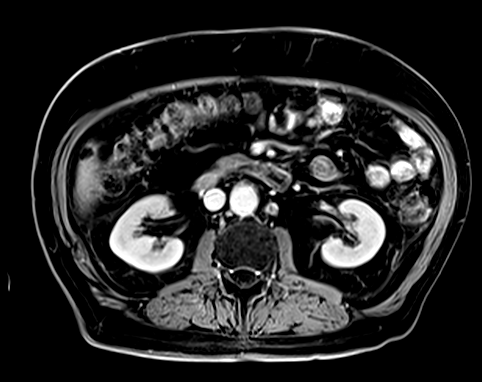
MRI abdomen, liver protocol, transverse image.
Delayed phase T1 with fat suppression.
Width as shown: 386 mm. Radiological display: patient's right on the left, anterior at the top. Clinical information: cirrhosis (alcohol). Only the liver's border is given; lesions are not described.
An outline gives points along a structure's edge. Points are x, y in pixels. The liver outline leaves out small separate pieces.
The outline of the liver runs through 84,147 95,148 95,169 88,186 87,204 78,206 75,202 75,165 77,163 79,153.